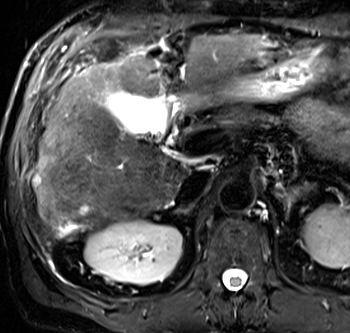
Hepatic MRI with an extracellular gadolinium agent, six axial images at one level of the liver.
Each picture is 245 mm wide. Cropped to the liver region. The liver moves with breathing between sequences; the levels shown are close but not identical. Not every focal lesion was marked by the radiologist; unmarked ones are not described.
(1/6) Fat-suppressed T2. A lesion of 10 mm in segment 6 is hyperintense on T2.
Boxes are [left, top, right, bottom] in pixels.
Bounding box of the lesion: [79, 203, 88, 216].
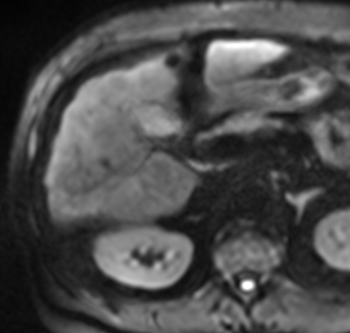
(2/6) Diffusion-weighted, high b-value (b = 600). The lesion is not visible on high b-value diffusion.
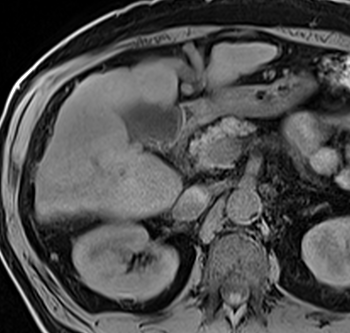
(3/6) Fat-suppressed T1 before contrast. The lesion cannot be told from the liver on pre-contrast T1.
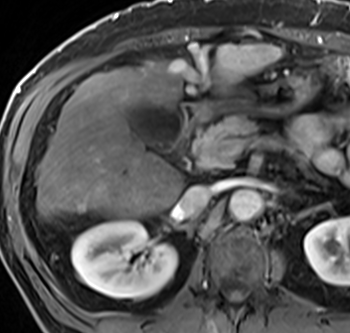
(4/6) T1 fat-sat after contrast, arterial phase. The lesion is brighter than the liver in the arterial phase. Position of the lesion: [78, 204, 87, 215].
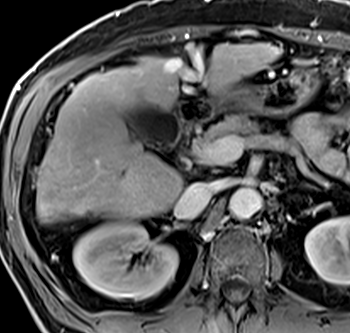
(5/6) Fat-suppressed T1, portal venous phase. The lesion remains hyperintense to the liver in the portal venous phase without washout and has no enhancing capsule. Position of the lesion: [76, 207, 86, 214].
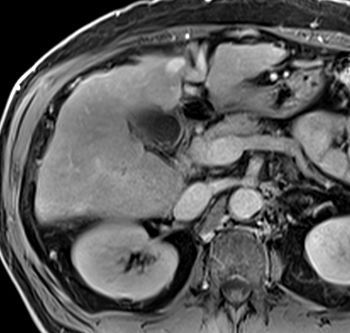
(6/6) Delayed phase T1 with fat suppression. The lesion remains hyperintense to the liver in the delayed phase without washout. The lesion lies within [77, 203, 88, 211].
- Impression: 10 mm segment 6 lesion. LI-RADS category LR-2 (probably benign). Recorded as a hemangioma.